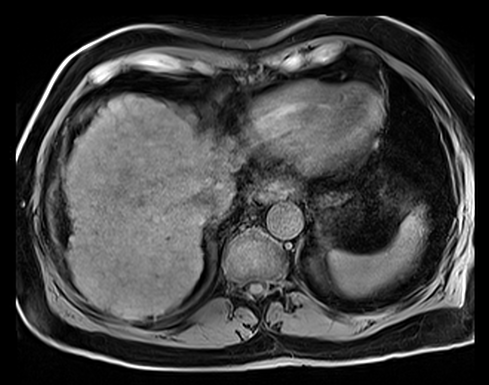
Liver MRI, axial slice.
Unenhanced T1 fat-sat.
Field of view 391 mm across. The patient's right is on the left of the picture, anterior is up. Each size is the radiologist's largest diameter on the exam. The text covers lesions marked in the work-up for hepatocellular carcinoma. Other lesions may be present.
Reading: There is a 31 mm lesion in segment IV. It is about isointense to the liver on pre-contrast T1. This slice passes off its center.
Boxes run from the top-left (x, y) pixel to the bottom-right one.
Bounding box of the lesion: (152, 148) to (180, 172).